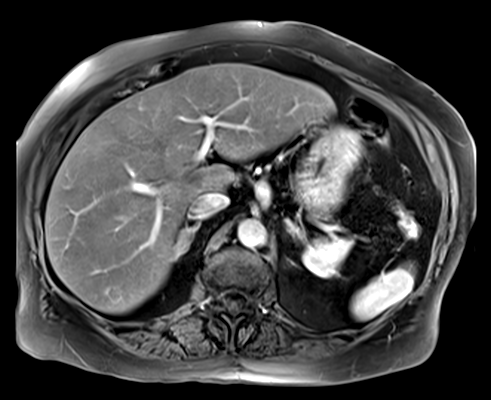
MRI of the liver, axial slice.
T1 fat-sat after contrast, portal venous phase.
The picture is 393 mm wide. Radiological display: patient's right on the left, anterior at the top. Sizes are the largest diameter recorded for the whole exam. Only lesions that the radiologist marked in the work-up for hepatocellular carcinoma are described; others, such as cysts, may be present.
A 16 mm segment VII nodule is seen. It has nearly the same signal as the liver in the portal venous phase and has an enhancing capsule. The radiologist also recorded washout in the portal venous phase, which is at most subtle on this image.
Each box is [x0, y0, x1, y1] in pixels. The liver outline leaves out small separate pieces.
On the whole exam it was read as LR-5 (definitely HCC). HCC by imaging criteria.
The liver lies within [46, 66, 333, 316].